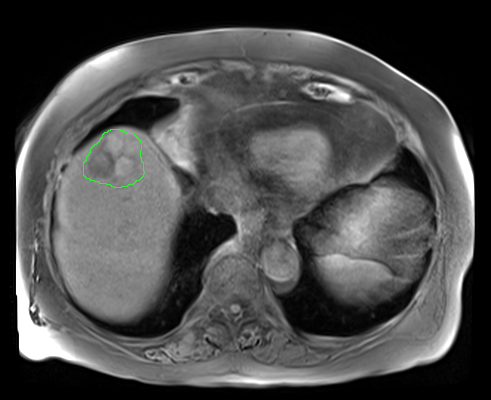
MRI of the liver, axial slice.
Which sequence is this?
Unenhanced T1 fat-sat.
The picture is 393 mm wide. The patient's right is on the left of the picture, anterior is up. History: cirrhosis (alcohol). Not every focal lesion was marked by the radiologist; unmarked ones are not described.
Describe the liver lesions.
Mass of 57 mm in segment VIII. It has nearly the same signal as the liver on pre-contrast T1.
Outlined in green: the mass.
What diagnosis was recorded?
On the whole exam it was read as LR-5, definitely HCC. Diagnosed as hepatocellular carcinoma on imaging.